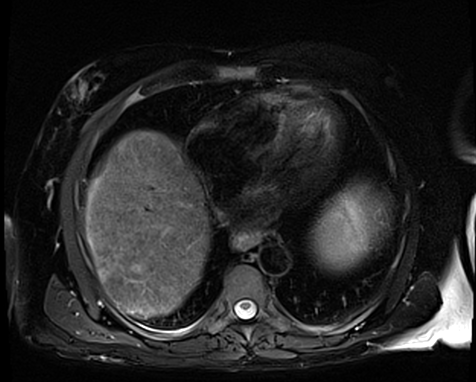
MRI abdomen, liver protocol, axial slice.
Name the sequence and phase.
Fat-suppressed T2.
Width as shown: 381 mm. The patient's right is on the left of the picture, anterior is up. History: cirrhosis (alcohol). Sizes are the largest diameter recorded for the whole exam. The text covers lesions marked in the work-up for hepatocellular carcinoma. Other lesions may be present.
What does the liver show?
A lesion of 13 mm in segment 7 is seen. It is hyperintense on T2. It is cut away from its widest part here.
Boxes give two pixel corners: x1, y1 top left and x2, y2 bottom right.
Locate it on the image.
Bounding box of the lesion: x1=131 y1=264 x2=140 y2=272.